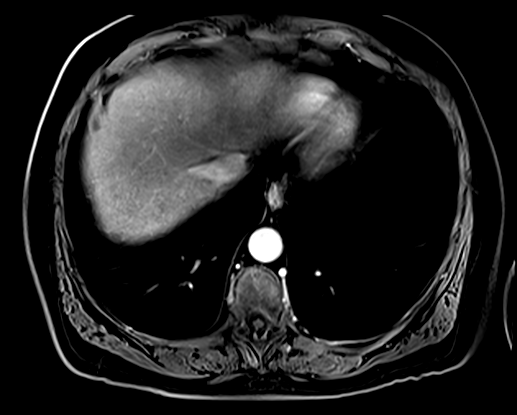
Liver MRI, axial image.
T1 fat-sat after contrast, portal venous phase.
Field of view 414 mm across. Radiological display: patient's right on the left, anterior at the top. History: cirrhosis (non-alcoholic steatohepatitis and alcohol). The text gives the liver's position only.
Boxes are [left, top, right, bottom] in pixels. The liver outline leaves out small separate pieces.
The liver lies within [87, 59, 293, 245].